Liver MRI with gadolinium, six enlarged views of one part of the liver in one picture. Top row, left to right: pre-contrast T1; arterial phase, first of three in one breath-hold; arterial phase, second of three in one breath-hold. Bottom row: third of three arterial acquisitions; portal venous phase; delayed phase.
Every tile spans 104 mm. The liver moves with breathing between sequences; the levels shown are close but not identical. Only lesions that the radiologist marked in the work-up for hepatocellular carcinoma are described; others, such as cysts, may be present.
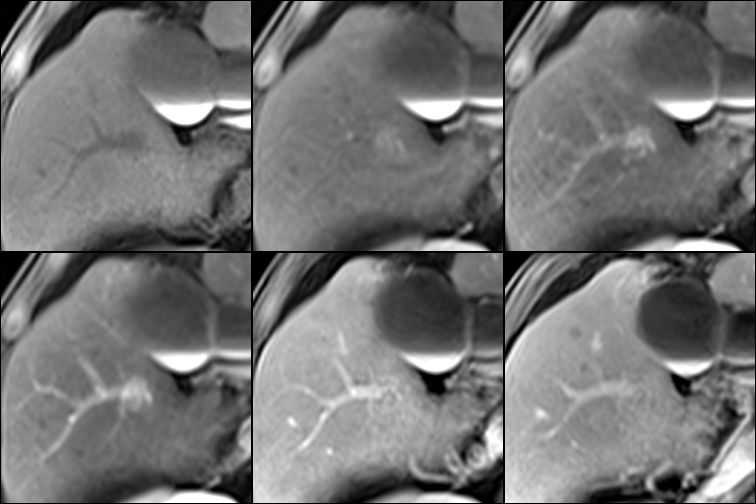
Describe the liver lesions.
An observation of 15 mm in segment V is seen. It has low signal on pre-contrast T1. It enhances more than the liver in the arterial phase. It shows no washout in the portal venous phase and has no enhancing capsule. It shows no washout in the delayed phase.
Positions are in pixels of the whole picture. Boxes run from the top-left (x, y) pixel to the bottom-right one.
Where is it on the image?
Position of the observation on the third arterial phase tile: (121, 377) to (146, 410).
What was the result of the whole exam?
Observation of 15 mm in segment V. LR-4, probably HCC. The major features alone give LR-3; ancillary features allow a step up to LR-4. Biopsy: moderately differentiated hepatocellular carcinoma.